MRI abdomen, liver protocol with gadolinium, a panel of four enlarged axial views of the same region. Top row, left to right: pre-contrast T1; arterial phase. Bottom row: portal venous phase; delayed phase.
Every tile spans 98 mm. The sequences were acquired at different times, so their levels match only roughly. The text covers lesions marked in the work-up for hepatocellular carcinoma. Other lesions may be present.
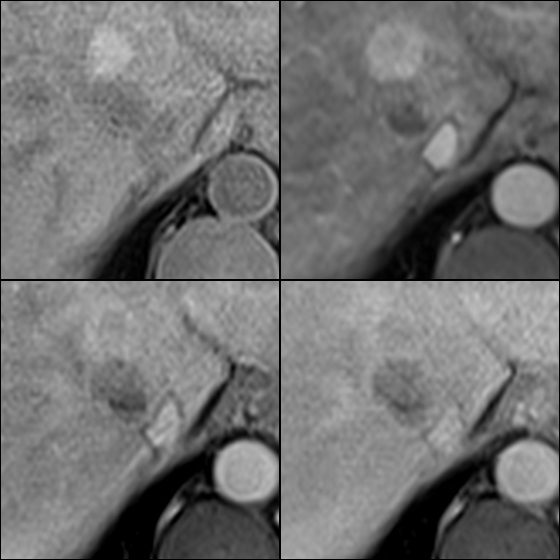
Description: There is a lesion of 2.8 cm in segment 8. It is darker than the liver on pre-contrast T1. It has nearly the same signal as the liver in the arterial phase. It is darker than the liver in the portal venous phase. It is darker than the liver in the delayed phase. An enhancing capsule was recorded for this lesion. Arterial phase hyperenhancement was recorded for this lesion but is not obvious on these views.
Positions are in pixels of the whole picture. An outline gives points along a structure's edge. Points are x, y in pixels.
On the portal venous phase tile, the outline of the 28 mm lesion in segment 8 runs through (117, 362) (134, 366) (152, 391) (152, 411) (144, 426) (119, 422) (92, 395) (95, 377). On the delayed phase tile, the outline of the 28 mm lesion in segment 8 runs through (389, 359) (415, 359) (420, 367) (420, 391) (427, 401) (427, 415) (419, 426) (399, 423) (377, 391) (377, 371).
Impression: Lesion of 2.8 cm in segment 8. Major features: arterial phase hyperenhancement and an enhancing capsule. Also recorded: necrosis. LI-RADS category LR-5 (definitely HCC). Biopsy showed hepatocellular carcinoma. Also in view: a lesion of 2.4 cm in segment 8 (LR-5, biopsy-proven HCC).